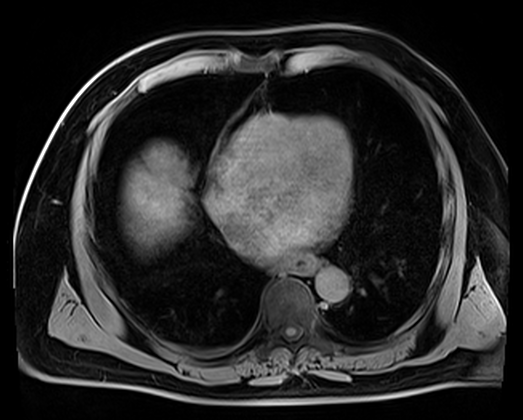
Hepatic MRI, fat-suppressed T1 before contrast, seven axial slices through the liver from superior to inferior.
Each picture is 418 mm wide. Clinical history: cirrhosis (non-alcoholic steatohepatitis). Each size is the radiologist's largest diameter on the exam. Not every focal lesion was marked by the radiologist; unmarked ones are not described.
Image 1 of 7
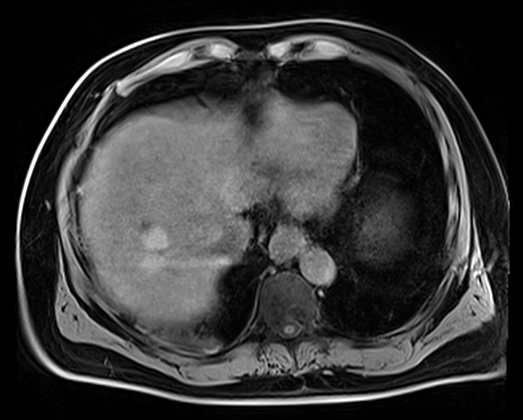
Image 2 of 7: A 2.6 cm nodule in segment 8 is hyperintense on pre-contrast T1.
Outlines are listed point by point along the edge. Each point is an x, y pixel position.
The outline of the nodule in segment 8 runs through 155,226 159,226 161,228 161,233 166,237 168,245 166,247 148,249 141,243 141,235 144,232 151,232.
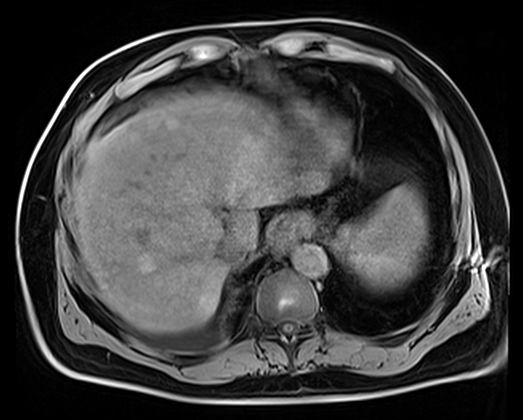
Image 3 of 7: A segment 2 nodule is visible on pre-contrast T1. Outline of the nodule in segment 2: 166,117 177,119 179,124 172,129 167,127 165,122.
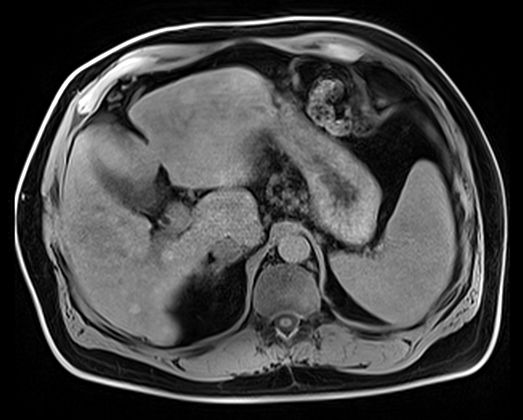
Image 4 of 7: A 3.2 cm mass in segment 4 can be seen on pre-contrast T1. Outline of the mass in segment 4: 105,143 114,144 126,154 126,164 128,169 124,175 121,175 118,172 113,172 108,167 103,166 101,163 100,146.
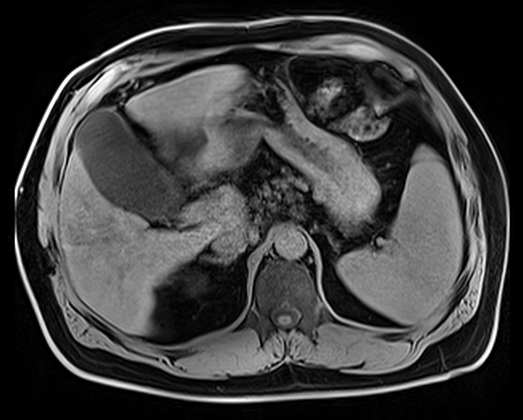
Image 5 of 7: A nodule of 2.1 cm in segment 6 has nearly the same signal as the liver on pre-contrast T1. The outline of the nodule in segment 6 runs through 97,256 104,256 107,259 107,268 105,271 100,273 93,268 93,260.
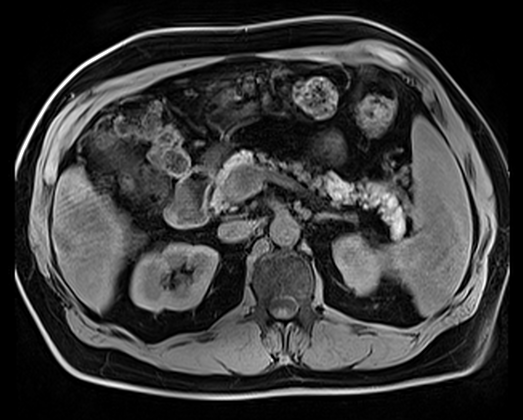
Image 6 of 7: A nodule of 1.8 cm in segment 5 can be seen on pre-contrast T1. Outline of the nodule in segment 5: 73,186 79,186 84,189 84,198 77,203 74,203 68,196 69,190.
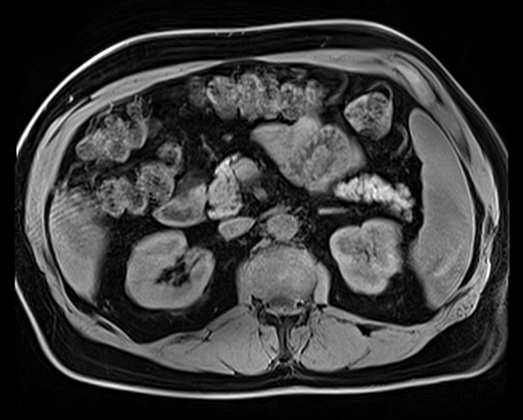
Image 7 of 7
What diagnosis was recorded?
Five lesions marked on this exam: 3.2 cm mass in segment 4, LR-5, HCC by imaging; 1.8 cm nodule in segment 5, LR-4, presumed dysplastic nodule; segment 2 nodule, LR-4, presumed dysplastic nodule; nodule of 2.1 cm in segment 6, LR-3, presumed dysplastic nodule; 2.6 cm segment 8 nodule, LR-3, presumed dysplastic nodule. Recorded pattern: single tumor; Barcelona criteria: early stage. The radiologist recorded moderate cirrhotic distortion and varices as a sign of portal hypertension.